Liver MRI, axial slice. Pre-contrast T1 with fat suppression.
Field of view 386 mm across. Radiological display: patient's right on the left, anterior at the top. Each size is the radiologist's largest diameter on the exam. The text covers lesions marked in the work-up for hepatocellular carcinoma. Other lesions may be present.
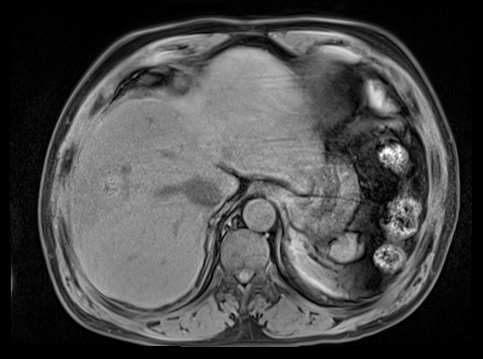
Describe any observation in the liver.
2.1 cm segment VIII lesion. It is about isointense to the liver on pre-contrast T1. This image shows a 3.7 cm segment VIII lesion. It is about isointense to the liver on pre-contrast T1. It is cut away from its widest part here.
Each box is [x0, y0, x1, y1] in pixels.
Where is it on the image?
Position of the 21 mm lesion in segment VIII: [72, 194, 92, 212]. The 37 mm lesion in segment VIII lies within [101, 176, 122, 198].
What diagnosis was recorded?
Whole exam. The 21 mm lesion in segment VIII: LR-5, HCC by imaging. The 37 mm lesion in segment VIII: LR-5, biopsy-proven HCC.